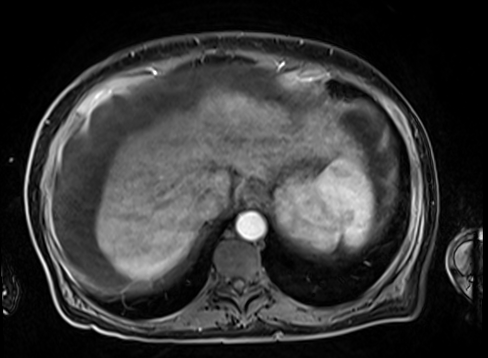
Hepatic MRI, axial slice.
Fat-suppressed T1, arterial phase.
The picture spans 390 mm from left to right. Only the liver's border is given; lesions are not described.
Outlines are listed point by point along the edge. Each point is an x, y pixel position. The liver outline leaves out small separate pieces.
The outline of the liver runs through (230, 89) (250, 91) (274, 101) (306, 109) (314, 114) (332, 119) (352, 139) (359, 149) (364, 162) (357, 162) (350, 165) (345, 161) (329, 157) (304, 157) (298, 161) (293, 168) (290, 168) (271, 179) (266, 180) (261, 177) (248, 179) (241, 187) (238, 185) (235, 187) (226, 209) (218, 213) (204, 227) (194, 243) (179, 260) (163, 272) (156, 275) (141, 277) (129, 275) (116, 266) (106, 256) (100, 245) (97, 231) (98, 195) (117, 149) (136, 132) (164, 118) (174, 111) (195, 109) (213, 93).